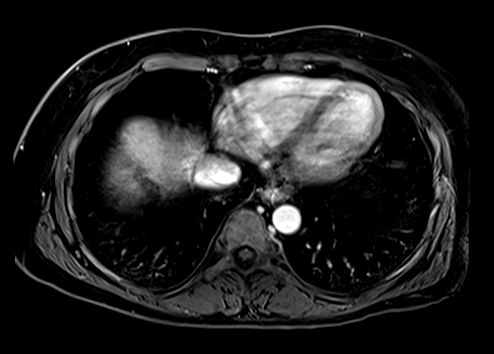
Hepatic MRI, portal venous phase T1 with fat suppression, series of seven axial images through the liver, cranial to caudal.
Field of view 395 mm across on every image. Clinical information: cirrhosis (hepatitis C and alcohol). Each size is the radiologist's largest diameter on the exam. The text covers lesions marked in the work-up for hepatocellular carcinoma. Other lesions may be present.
(1/7)
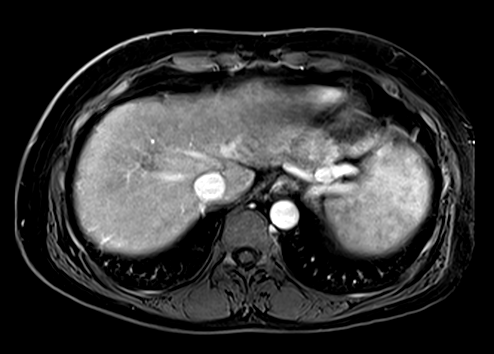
(2/7) A mass of 37 mm in segment 2 is about isointense to the liver in the portal venous phase and shows no capsule.
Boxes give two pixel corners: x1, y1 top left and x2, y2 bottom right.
Position of the mass in segment 2: x1=288 y1=133 x2=330 y2=168.
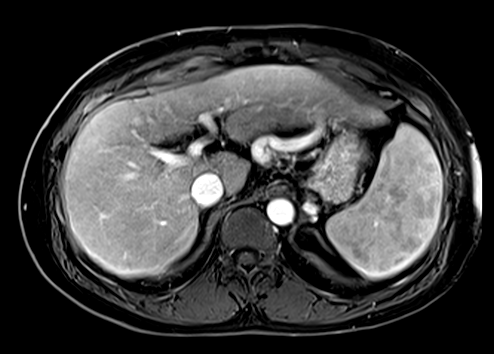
(3/7) A nodule of 9 mm in segment 8 remains hyperintense to the liver in the portal venous phase without washout and has no enhancing capsule. The nodule in segment 8 lies within x1=132 y1=117 x2=141 y2=125.
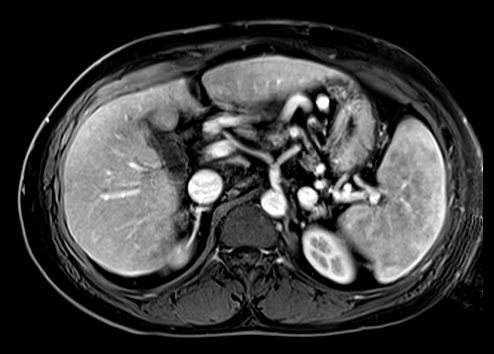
(4/7) A 6 mm nodule in segment 6 remains hyperintense to the liver in the portal venous phase without washout and shows no capsule. Position of the nodule in segment 6: x1=92 y1=236 x2=97 y2=241.
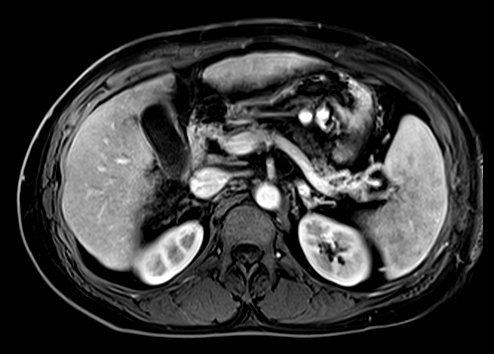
(5/7)
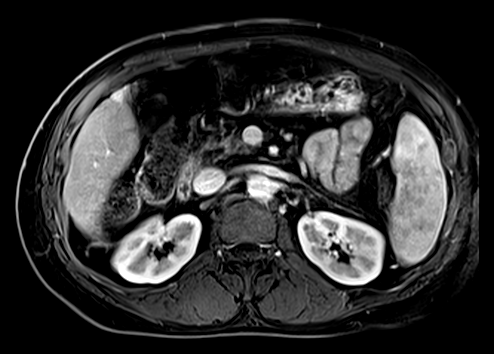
(6/7) A 12 mm nodule in segment 5 is brighter than the liver in the portal venous phase and shows no capsule. Bounding box of the nodule in segment 5: x1=111 y1=90 x2=124 y2=104.
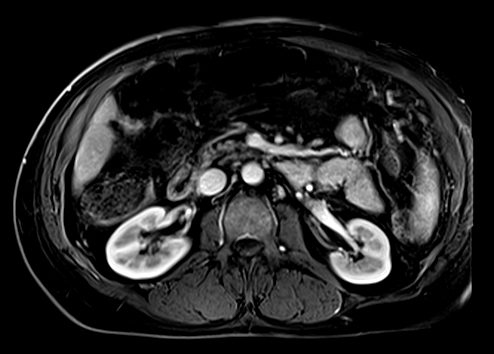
(7/7)
- Findings: The 12 mm nodule in segment 4 cannot be told from the liver in the portal venous phase.
- Impression: Marked on the whole exam (five): nodule of 12 mm in segment 5, LR-5, HCC by imaging; nodule of 9 mm in segment 8, LR-4, presumed dysplastic nodule; 6 mm segment 6 nodule, LR-4, presumed dysplastic nodule; 12 mm segment 4 nodule, LR-4, presumed dysplastic nodule; mass of 37 mm in segment 2, LR-5, HCC by imaging. Multiple tumors, beyond early stage by the Barcelona criteria. The radiologist recorded mild cirrhotic distortion and varices as a sign of portal hypertension.